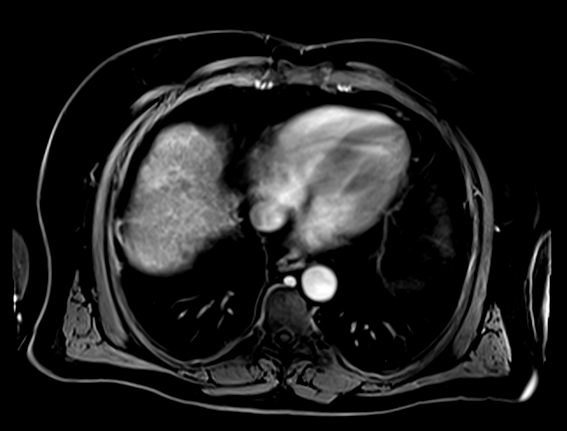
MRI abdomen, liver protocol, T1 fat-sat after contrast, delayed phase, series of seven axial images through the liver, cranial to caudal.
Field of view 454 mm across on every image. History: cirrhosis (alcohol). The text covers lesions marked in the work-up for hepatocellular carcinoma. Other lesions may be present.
Image 1 of 7
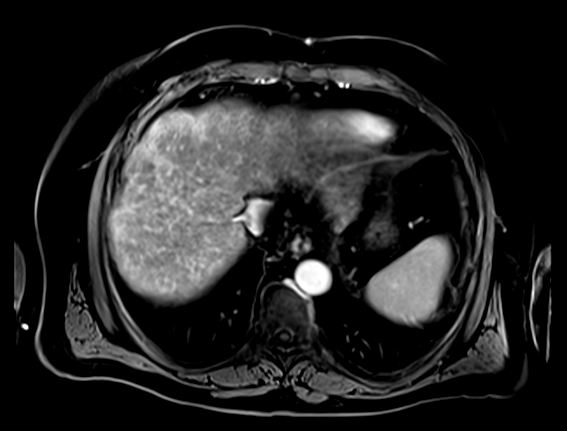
Image 2 of 7
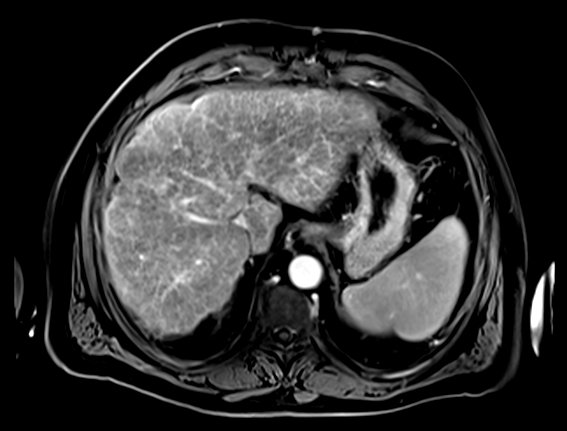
Image 3 of 7
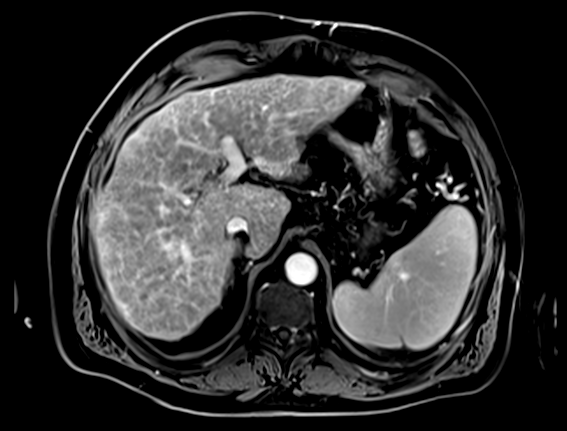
Image 4 of 7
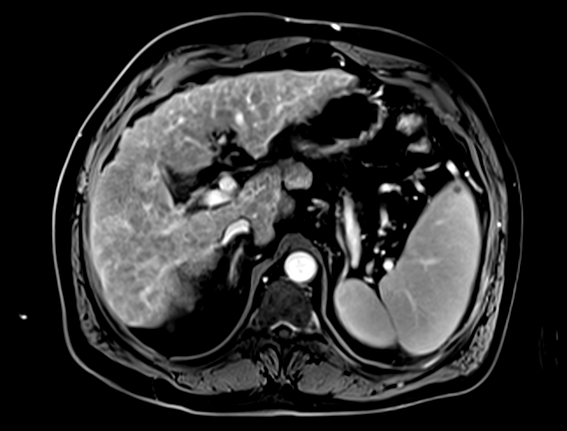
Image 5 of 7: A 48 mm segment 5 observation is brighter than the liver in the delayed phase.
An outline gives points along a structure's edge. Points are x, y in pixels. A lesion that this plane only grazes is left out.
Outline of the observation: 137,165 154,166 159,171 159,178 157,182 150,188 142,190 133,184 133,170.
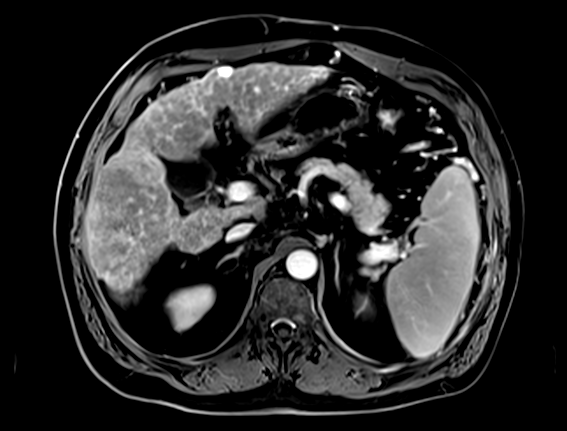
Image 6 of 7: The observation is seen again. The outline of the observation runs through 142,147 146,147 162,165 162,179 158,183 141,183 139,181 135,181 132,178 130,171 124,164 124,155 128,151 138,150.
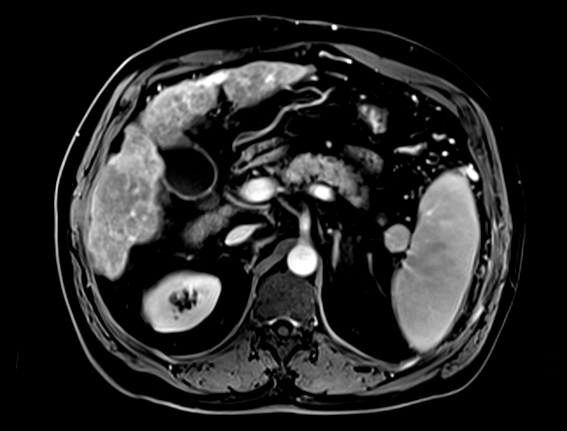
Image 7 of 7: The observation is seen again. The outline of the observation runs through 146,140 153,145 155,154 164,163 162,174 152,185 128,172 119,172 110,161 114,156 132,154 142,147.
{"impression": "One lesion marked on this exam: 48 mm segment 5 observation, LR-5, biopsy-proven HCC. Single tumor, early stage by the Barcelona criteria. Background liver as recorded for the exam: extensive cirrhotic distortion, a nodular contour and varices as a sign of portal hypertension."}